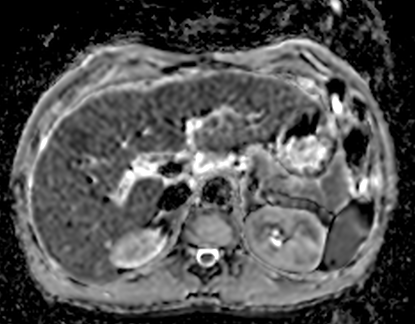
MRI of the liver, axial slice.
ADC map.
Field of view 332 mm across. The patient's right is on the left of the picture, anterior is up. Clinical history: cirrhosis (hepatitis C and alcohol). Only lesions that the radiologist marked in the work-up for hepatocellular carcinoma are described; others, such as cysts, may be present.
Description: Lesion of 22 mm in segment 5. It has a lower ADC than the liver.
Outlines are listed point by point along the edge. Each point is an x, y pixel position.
Outline of the lesion: 74,132 81,132 85,136 84,149 77,150 72,145 72,135.
IMPRESSION: Reading of the full exam: LI-RADS category LR-5 (definitely HCC). Biopsy showed poorly differentiated hepatocellular carcinoma.